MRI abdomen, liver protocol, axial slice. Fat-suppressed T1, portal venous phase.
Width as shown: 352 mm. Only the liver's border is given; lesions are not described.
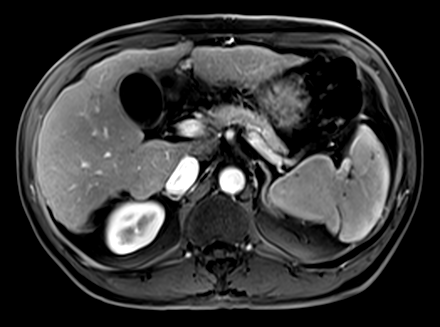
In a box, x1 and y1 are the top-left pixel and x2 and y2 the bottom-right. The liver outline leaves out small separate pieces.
Bounding box of the liver: x1=39 y1=48 x2=288 y2=231.